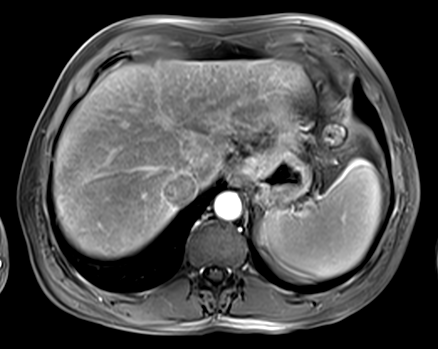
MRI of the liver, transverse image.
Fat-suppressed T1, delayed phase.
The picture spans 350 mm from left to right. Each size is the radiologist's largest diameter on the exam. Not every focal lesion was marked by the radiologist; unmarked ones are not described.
32 mm lesion in segment VII. It is darker than the liver in the delayed phase (washout) and has an enhancing capsule.
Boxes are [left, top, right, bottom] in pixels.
The lesion lies within [163, 173, 197, 207].